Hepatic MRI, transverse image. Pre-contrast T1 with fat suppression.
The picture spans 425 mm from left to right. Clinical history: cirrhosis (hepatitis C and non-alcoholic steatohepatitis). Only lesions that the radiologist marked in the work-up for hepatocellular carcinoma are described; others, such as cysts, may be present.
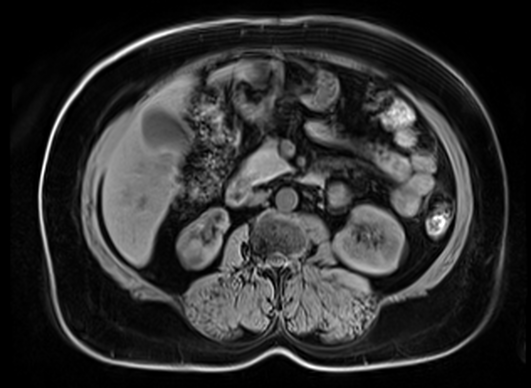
FINDINGS: There is an 18 mm segment 5 lesion. It has low signal on pre-contrast T1.
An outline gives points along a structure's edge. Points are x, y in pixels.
Outline of the lesion: (158, 165) (168, 166) (170, 168) (170, 174) (167, 177) (158, 175) (155, 170).
Summary: On the whole exam it was read as LR-5, definitely HCC. Diagnosed as hepatocellular carcinoma on imaging.